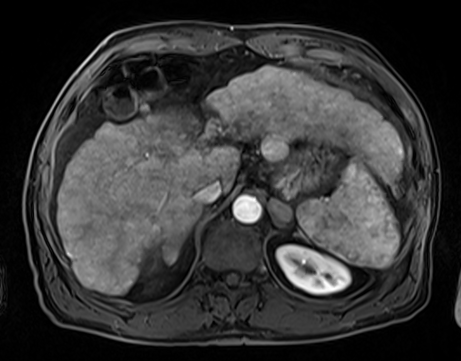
Hepatic MRI, axial slice.
Arterial phase T1 with fat suppression.
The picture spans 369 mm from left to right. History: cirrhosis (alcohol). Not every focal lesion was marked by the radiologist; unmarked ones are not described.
Findings: A lesion of 16 mm in segment 7 is seen. It is brighter than the liver in the arterial phase.
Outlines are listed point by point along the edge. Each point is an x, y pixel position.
Outline of the lesion: (104, 273) (113, 274) (113, 287) (107, 288) (101, 285) (102, 275).
IMPRESSION: With all sequences, the radiologist's category is LI-RADS LR-3. Recorded as a presumed dysplastic nodule; not diagnosed as HCC.